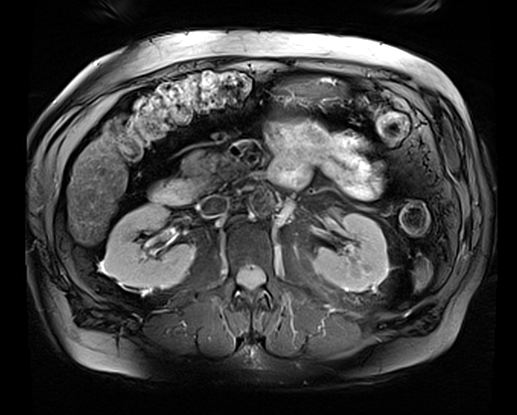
MRI of the liver, transverse image.
T2 with fat suppression.
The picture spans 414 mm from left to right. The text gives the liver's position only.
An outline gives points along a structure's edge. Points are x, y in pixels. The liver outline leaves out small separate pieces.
The liver's border passes through 109,136 114,136 123,152 126,168 125,187 120,196 114,201 114,208 105,223 100,237 90,246 88,244 83,244 77,238 74,232 74,227 69,219 69,207 71,204 69,200 69,187 83,157 103,137.